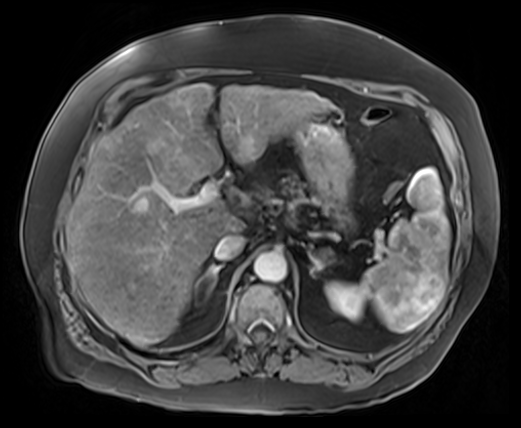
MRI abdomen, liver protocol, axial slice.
Arterial phase T1 with fat suppression.
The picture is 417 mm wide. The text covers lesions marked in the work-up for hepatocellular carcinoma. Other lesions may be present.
14 mm lesion in segment 5. It shows arterial phase hyperenhancement. There is a lesion of 25 mm in segment 3. It is brighter than the liver in the arterial phase.
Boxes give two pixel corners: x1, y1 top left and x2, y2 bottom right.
Bounding box of the lesion in segment 5: x1=134 y1=198 x2=148 y2=212. Bounding box of the lesion in segment 3: x1=239 y1=135 x2=263 y2=157. Whole exam. The lesion in segment 5: LR-5, HCC by imaging. The lesion in segment 3: LR-5, HCC by imaging.